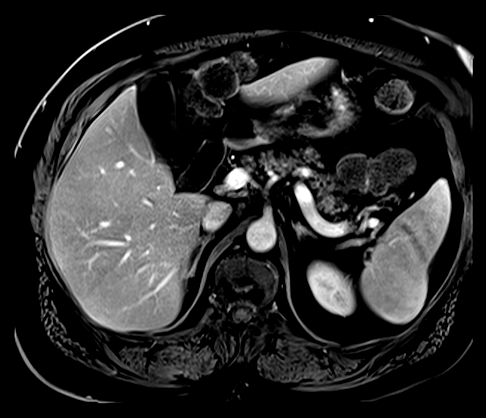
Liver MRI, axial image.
Portal venous phase T1 with fat suppression.
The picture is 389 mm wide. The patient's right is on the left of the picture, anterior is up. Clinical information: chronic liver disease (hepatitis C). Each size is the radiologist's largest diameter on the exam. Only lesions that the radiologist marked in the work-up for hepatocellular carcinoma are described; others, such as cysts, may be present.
This patient had no HCC.
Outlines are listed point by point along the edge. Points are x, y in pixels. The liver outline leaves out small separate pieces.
The outline of the liver runs through (130, 89) (132, 89) (134, 94) (135, 122) (137, 124) (138, 133) (157, 163) (168, 172) (169, 181) (171, 183) (171, 196) (201, 196) (205, 199) (197, 227) (196, 245) (184, 260) (180, 270) (180, 276) (178, 278) (178, 295) (180, 297) (180, 305) (177, 313) (170, 321) (155, 327) (119, 327) (117, 325) (107, 324) (93, 316) (81, 303) (77, 294) (66, 280) (52, 244) (53, 202) (56, 190) (62, 181) (66, 168) (98, 121) (111, 107) (111, 105). Another part of it: (312, 59) (331, 59) (333, 64) (319, 79) (273, 100) (253, 101) (245, 94) (245, 87) (258, 83) (288, 69) (295, 68).